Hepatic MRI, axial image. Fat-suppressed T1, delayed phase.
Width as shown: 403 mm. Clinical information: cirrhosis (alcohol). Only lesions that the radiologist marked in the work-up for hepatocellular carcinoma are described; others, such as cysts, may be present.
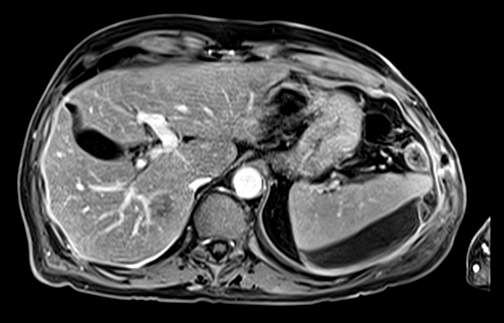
Findings: Mass of 35 mm in segment 7. It washes out in the delayed phase. This slice passes off its center. An enhancing capsule in the delayed phase was recorded for this lesion.
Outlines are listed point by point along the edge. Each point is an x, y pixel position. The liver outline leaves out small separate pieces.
The outline of the mass runs through (161, 199) (174, 199) (181, 205) (184, 211) (182, 224) (177, 227) (169, 227) (167, 225) (161, 224) (154, 217) (154, 206).
Conclusion: On the whole exam it was read as LI-RADS LR-5. Biopsy: well differentiated hepatocellular carcinoma.
The outline of the liver runs through (247, 65) (288, 65) (288, 68) (278, 89) (277, 95) (273, 99) (269, 108) (254, 124) (237, 138) (233, 145) (233, 157) (222, 168) (222, 171) (214, 180) (205, 188) (199, 190) (193, 198) (190, 206) (190, 214) (185, 222) (184, 231) (153, 256) (133, 257) (131, 259) (102, 259) (100, 257) (90, 257) (79, 253) (68, 241) (57, 222) (49, 214) (44, 201) (45, 147) (49, 143) (50, 136) (57, 125) (60, 108) (71, 90) (80, 82) (85, 81) (92, 76) (100, 76) (102, 74) (143, 73) (145, 71) (155, 71) (162, 68) (230, 68) (232, 66).